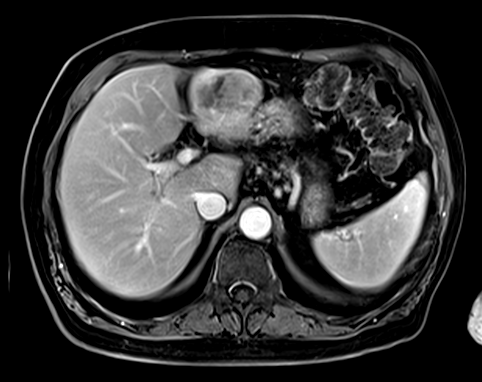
MRI abdomen, liver protocol, axial image.
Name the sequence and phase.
Portal venous phase T1 with fat suppression.
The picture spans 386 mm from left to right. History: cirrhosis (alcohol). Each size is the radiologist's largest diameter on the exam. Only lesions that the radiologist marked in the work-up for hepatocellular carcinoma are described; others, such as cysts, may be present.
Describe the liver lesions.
This image shows a 62 mm mass in segments 2 and 3. It washes out in the portal venous phase. The radiologist also recorded an enhancing capsule in the portal venous phase.
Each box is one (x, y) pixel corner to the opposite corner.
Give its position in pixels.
Position of the mass: (197, 69) to (268, 115).
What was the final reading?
With all sequences, the radiologist's category is LI-RADS category LR-5 (definitely HCC). HCC by imaging criteria.